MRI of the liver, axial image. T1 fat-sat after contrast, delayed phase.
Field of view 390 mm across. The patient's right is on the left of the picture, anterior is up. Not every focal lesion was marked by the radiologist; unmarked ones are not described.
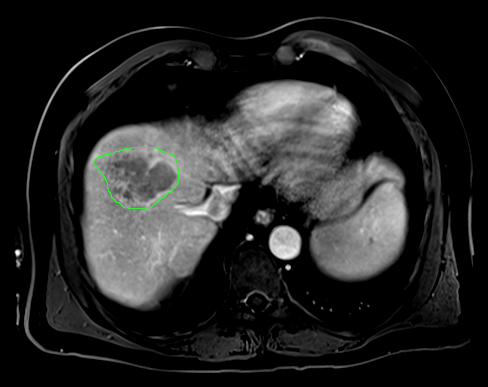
{"findings": "This image shows a 70 mm mass in segment 8. It is darker than the liver in the delayed phase (washout). The radiologist also recorded an enhancing capsule in the delayed phase.",
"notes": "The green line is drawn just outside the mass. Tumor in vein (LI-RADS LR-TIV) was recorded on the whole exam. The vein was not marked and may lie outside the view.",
"impression": "Recorded diagnosis: HCC."}